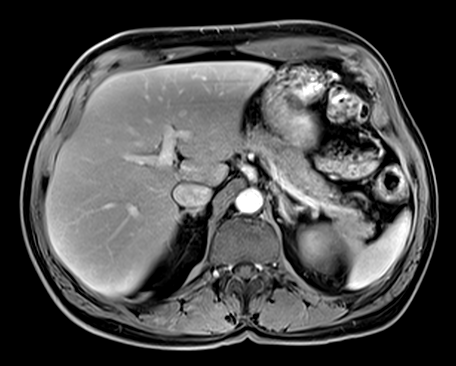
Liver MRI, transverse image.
Portal venous phase T1 with fat suppression.
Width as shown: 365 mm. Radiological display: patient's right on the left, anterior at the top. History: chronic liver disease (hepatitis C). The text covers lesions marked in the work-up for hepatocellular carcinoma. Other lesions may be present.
Conclusion: No HCC was found on this exam.
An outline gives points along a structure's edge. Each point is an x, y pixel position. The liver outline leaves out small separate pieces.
The outline of the liver runs through 218,62 248,62 256,65 264,65 271,69 271,72 266,78 255,85 243,98 237,109 236,141 234,143 234,147 228,156 218,160 218,162 225,167 225,173 214,184 200,180 181,180 169,190 169,199 176,207 177,212 165,241 141,282 130,290 122,293 104,290 91,284 74,270 60,255 50,232 50,224 48,222 48,204 50,202 51,187 53,185 56,167 63,147 80,130 93,96 105,81 111,80 120,75 132,74 134,72 148,72 184,65 206,65.